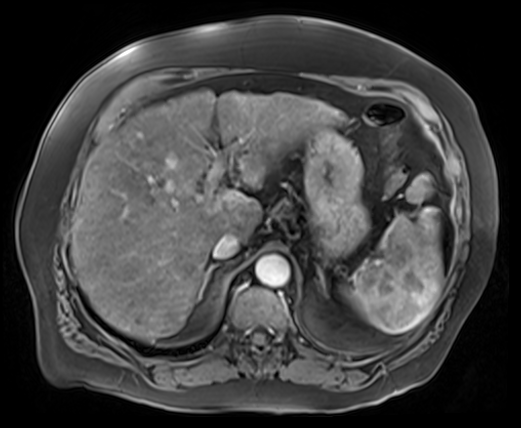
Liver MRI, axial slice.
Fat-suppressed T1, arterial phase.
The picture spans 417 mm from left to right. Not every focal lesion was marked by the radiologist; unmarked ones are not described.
There is a 15 mm nodule in segment IV. It is hyperenhancing in the arterial phase.
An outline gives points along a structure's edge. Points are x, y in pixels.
Outline of the nodule: 172,151 177,157 177,162 173,169 171,169 166,161 168,153. Reading of the full exam: LR-4, probably HCC. The radiologist's working diagnosis was a dysplastic nodule.